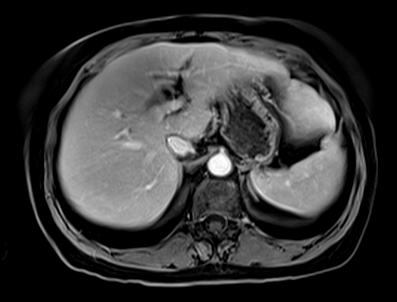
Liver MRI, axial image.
T1 fat-sat after contrast, portal venous phase.
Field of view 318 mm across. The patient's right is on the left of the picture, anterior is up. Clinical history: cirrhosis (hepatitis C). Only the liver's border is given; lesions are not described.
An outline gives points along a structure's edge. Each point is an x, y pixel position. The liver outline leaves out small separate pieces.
The liver's border passes through (155, 43) (187, 44) (189, 46) (215, 46) (237, 52) (251, 53) (270, 59) (282, 65) (288, 71) (291, 78) (307, 84) (315, 97) (324, 101) (328, 105) (333, 115) (334, 129) (308, 140) (291, 140) (283, 126) (282, 105) (285, 97) (283, 84) (267, 74) (248, 74) (246, 76) (238, 77) (224, 83) (208, 95) (206, 98) (208, 119) (193, 137) (188, 138) (184, 135) (175, 134) (173, 132) (166, 132) (163, 135) (163, 148) (165, 153) (173, 161) (178, 163) (178, 177) (172, 195) (159, 217) (151, 223) (136, 229) (122, 229) (120, 227) (106, 226) (89, 220) (69, 200) (59, 180) (59, 151) (68, 126) (69, 118) (78, 102) (84, 97) (93, 82) (107, 66) (133, 50).